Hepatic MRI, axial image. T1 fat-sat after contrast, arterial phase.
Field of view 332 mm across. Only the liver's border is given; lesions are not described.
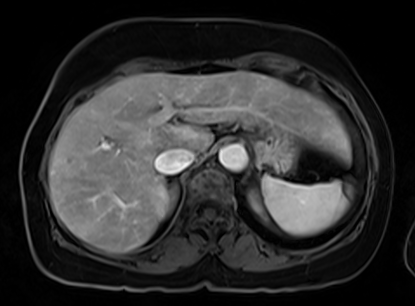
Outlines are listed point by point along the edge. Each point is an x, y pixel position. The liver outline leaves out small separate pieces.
Liver outline: (235, 74) (246, 74) (260, 77) (292, 89) (303, 96) (325, 105) (335, 114) (343, 127) (347, 140) (349, 159) (343, 163) (335, 156) (307, 145) (293, 133) (280, 129) (245, 128) (238, 123) (227, 125) (207, 124) (188, 121) (182, 117) (176, 117) (174, 119) (176, 122) (209, 129) (211, 139) (209, 144) (202, 150) (184, 146) (170, 146) (162, 149) (154, 158) (152, 165) (157, 182) (159, 217) (152, 232) (139, 244) (126, 248) (114, 248) (103, 246) (89, 240) (75, 233) (71, 229) (62, 216) (56, 203) (50, 172) (57, 148) (65, 130) (75, 115) (82, 108) (110, 89) (140, 76) (210, 77).